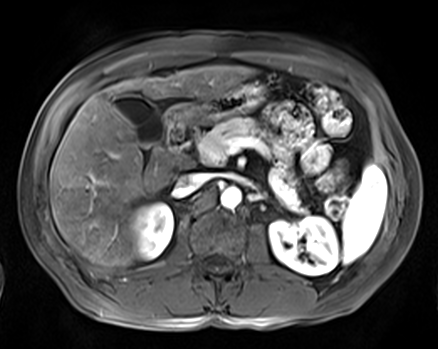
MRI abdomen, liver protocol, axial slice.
T1 fat-sat after contrast, arterial phase.
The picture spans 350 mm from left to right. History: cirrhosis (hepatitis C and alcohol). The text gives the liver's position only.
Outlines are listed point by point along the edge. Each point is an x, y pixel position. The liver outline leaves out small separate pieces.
Liver outline: (212, 67) (247, 67) (262, 71) (247, 78) (242, 78) (236, 84) (215, 95) (171, 95) (154, 100) (143, 90) (136, 90) (123, 91) (110, 97) (108, 103) (113, 116) (131, 131) (135, 145) (140, 151) (141, 173) (146, 170) (155, 151) (166, 151) (183, 156) (192, 161) (192, 165) (181, 167) (166, 184) (155, 192) (138, 195) (132, 201) (128, 209) (126, 224) (135, 239) (135, 254) (128, 264) (103, 263) (82, 254) (60, 230) (54, 209) (54, 178) (60, 152) (65, 138) (74, 127) (82, 108) (94, 94) (123, 82) (166, 79) (194, 70) (210, 69).